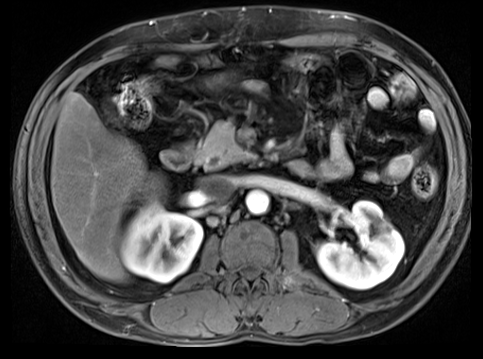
Hepatic MRI, axial slice.
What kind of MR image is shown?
T1 fat-sat after contrast, arterial phase.
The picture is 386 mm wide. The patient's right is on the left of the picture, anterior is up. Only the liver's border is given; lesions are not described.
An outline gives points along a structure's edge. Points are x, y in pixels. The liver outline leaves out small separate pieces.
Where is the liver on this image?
The liver's border passes through 72,98 78,98 94,114 99,127 108,137 124,142 134,151 141,161 142,171 148,185 147,187 138,189 131,195 130,199 120,209 112,229 113,252 122,270 123,278 108,277 94,269 84,260 71,238 56,203 54,194 54,170 56,156 58,153 63,120.